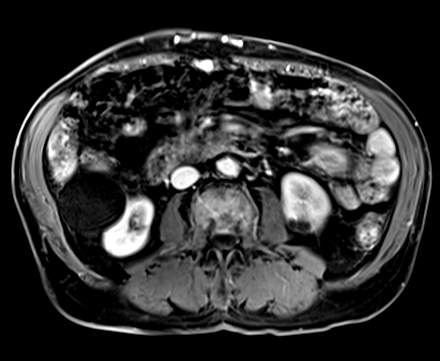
MRI of the liver, axial slice.
T1 fat-sat after contrast, portal venous phase.
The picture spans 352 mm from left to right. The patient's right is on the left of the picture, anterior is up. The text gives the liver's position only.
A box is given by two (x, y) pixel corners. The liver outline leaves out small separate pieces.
Bounding box of the liver: (46, 114)-(68, 166).